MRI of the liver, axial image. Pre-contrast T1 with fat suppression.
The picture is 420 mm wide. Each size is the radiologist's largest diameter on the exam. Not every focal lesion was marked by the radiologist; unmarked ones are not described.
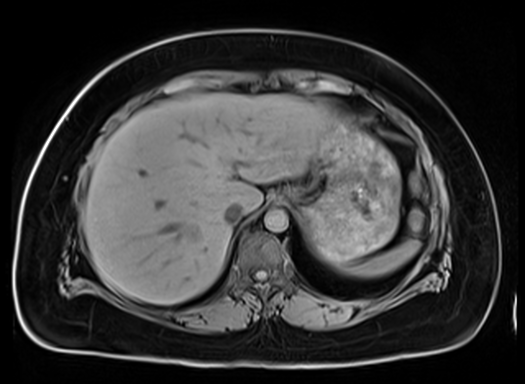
This image shows a 21 mm segment 7 lesion. It has low signal on pre-contrast T1. On the whole exam it was read as LI-RADS LR-5. Biopsy: well differentiated hepatocellular carcinoma.